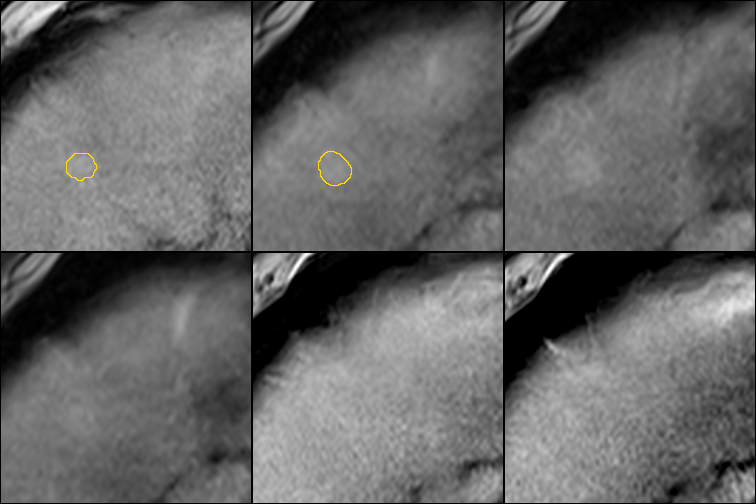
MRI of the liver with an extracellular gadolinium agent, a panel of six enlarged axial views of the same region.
Top row, left to right: pre-contrast T1; first of three arterial acquisitions; second of three arterial acquisitions. Bottom row: arterial phase, third of three in one breath-hold; portal venous phase; delayed phase.
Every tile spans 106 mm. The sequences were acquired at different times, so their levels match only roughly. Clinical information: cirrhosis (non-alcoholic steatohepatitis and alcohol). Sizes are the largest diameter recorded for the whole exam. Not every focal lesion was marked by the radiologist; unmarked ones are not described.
This image shows a 15 mm segment 8 nodule. It is mildly hyperintense on pre-contrast T1. It enhances more than the liver in the arterial phase. It has no correlate in the portal venous phase or in the delayed phase.
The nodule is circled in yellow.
Major LI-RADS features recorded: arterial phase hyperenhancement. LR-3, intermediate probability of malignancy. The radiologist's working diagnosis was a dysplastic nodule.